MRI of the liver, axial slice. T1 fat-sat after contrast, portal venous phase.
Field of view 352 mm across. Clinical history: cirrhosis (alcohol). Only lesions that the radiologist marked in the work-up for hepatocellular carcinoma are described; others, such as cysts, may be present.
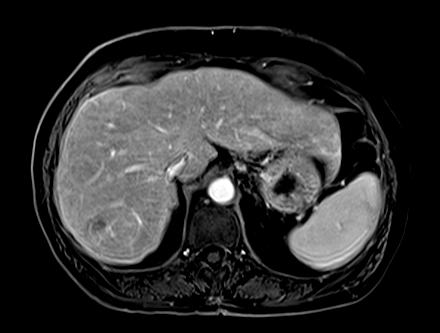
Description: A 30 mm segment 7 observation is seen. It washes out in the portal venous phase. An enhancing capsule in the portal venous phase was recorded for this lesion.
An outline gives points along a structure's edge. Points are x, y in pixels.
Outline of the observation: 92,218 99,218 101,221 107,222 111,230 111,235 116,242 116,246 105,245 98,242 93,237 89,232 89,225.
Summary: On the whole exam it was read as LI-RADS category LR-5 (definitely HCC). HCC by imaging criteria.